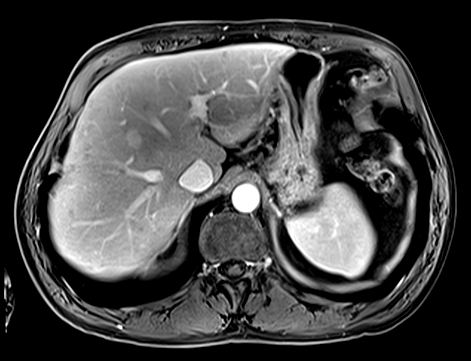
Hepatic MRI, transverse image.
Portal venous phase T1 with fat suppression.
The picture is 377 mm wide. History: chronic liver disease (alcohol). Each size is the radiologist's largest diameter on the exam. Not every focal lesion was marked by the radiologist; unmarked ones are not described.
- Impression: No hepatocellular carcinoma was diagnosed in this patient.